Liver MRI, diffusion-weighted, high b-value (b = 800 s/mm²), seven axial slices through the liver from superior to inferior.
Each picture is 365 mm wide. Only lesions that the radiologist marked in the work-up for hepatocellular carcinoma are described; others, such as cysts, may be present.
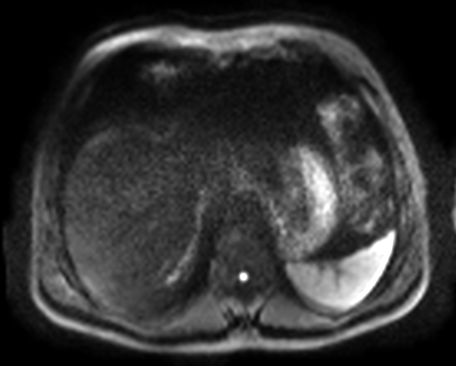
Image 1 of 7
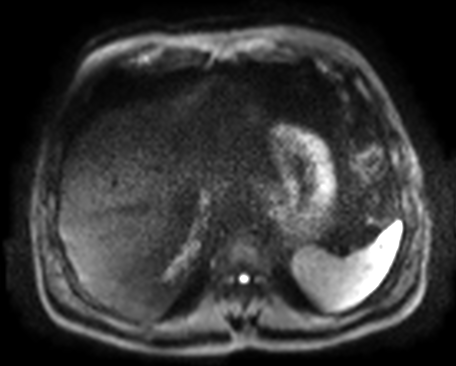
Image 2 of 7
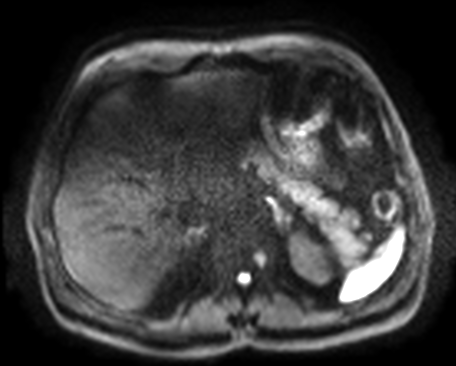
Image 3 of 7
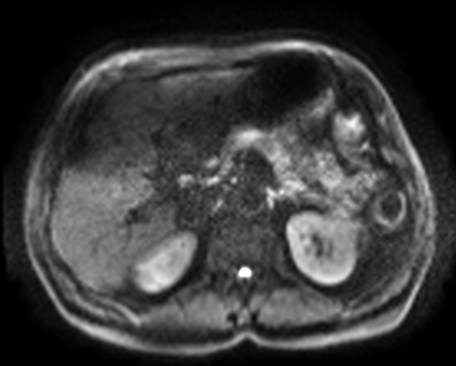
Image 4 of 7
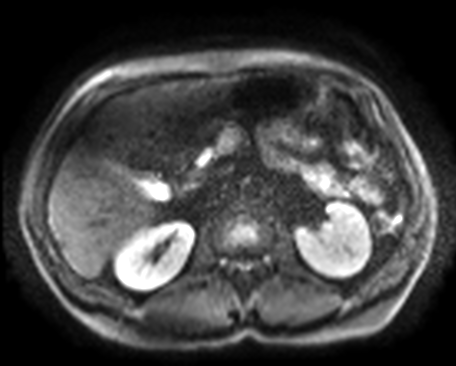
Image 5 of 7
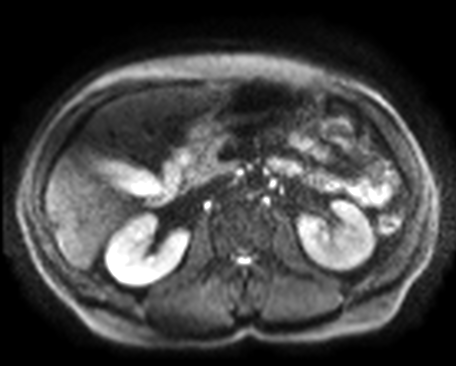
Image 6 of 7
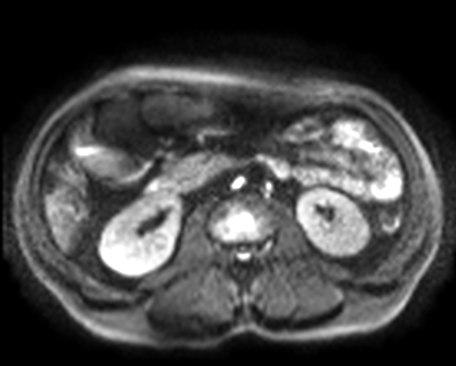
Image 7 of 7
{"impression": "This patient had no HCC. No cirrhosis was recorded."}